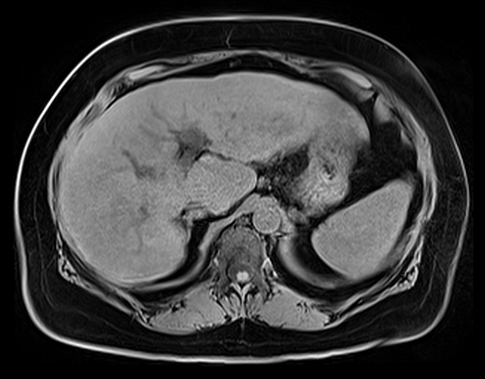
MRI of the liver, axial slice.
Fat-suppressed T1 before contrast.
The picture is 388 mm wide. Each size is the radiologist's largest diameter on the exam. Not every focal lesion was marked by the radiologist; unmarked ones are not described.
IMPRESSION: No hepatocellular carcinoma was diagnosed in this patient. Background: cirrhosis.